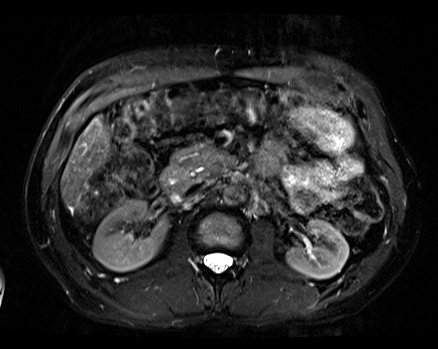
Liver MRI, transverse image.
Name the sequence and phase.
T2 with fat suppression.
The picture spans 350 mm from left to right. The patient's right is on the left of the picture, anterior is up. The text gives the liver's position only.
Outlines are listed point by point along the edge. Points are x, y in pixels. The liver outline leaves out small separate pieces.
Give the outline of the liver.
The outline of the liver runs through (98, 118) (100, 118) (102, 128) (108, 135) (107, 155) (91, 168) (80, 187) (77, 200) (73, 204) (69, 204) (62, 192) (64, 174) (75, 150) (76, 144).